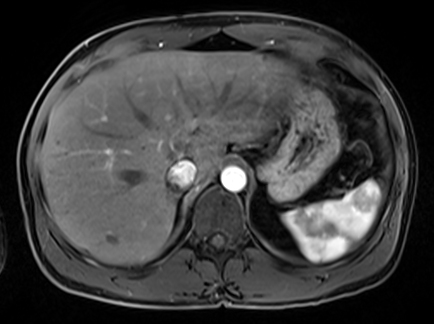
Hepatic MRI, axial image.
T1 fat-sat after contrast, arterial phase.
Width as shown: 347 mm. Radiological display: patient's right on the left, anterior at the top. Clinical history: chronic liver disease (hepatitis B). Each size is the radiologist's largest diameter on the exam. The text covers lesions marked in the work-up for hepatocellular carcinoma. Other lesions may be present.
Summary: This patient had no HCC.
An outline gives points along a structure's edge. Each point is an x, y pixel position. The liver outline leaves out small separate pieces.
Liver outline: 152,53 265,54 283,58 290,62 293,65 292,74 282,109 271,127 264,134 253,138 232,139 226,141 221,155 196,181 199,174 199,166 189,156 182,156 165,167 162,173 165,188 172,193 182,192 175,200 174,209 163,241 151,255 143,260 130,262 110,261 95,256 87,248 79,245 68,233 56,214 44,188 41,173 41,154 46,144 48,127 56,112 66,99 90,78 100,74 108,68 129,59.